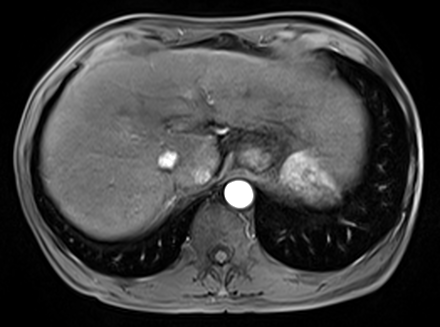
MRI abdomen, liver protocol, transverse image.
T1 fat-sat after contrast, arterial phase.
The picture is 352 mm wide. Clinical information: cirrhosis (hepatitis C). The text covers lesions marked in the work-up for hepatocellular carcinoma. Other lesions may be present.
An observation of 17 mm in segment I is seen. It enhances more than the liver in the arterial phase.
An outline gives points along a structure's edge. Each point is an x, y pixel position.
The outline of the observation runs through (197, 168) (206, 168) (209, 171) (209, 178) (204, 183) (195, 182) (195, 178) (192, 173).